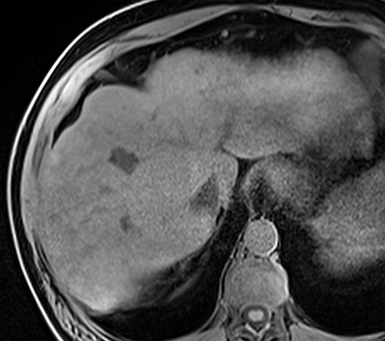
Liver MRI with gadolinium, one level of the liver on seven sequences.
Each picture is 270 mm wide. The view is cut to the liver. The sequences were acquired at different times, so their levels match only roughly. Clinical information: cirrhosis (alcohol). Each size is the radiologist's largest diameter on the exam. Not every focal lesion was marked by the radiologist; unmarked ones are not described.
Image 1 of 7: Pre-contrast T1 with fat suppression. A 15 mm segment 8 lesion is brighter than the liver on pre-contrast T1.
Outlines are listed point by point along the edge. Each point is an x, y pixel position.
Outline of the lesion: (56, 150) (61, 154) (63, 160) (59, 164) (50, 164) (48, 162) (48, 156).
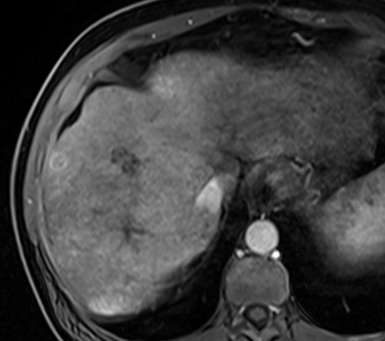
Image 2 of 7: T1 fat-sat after contrast, arterial phase. The lesion is brighter than the liver in the arterial phase. The outline of the lesion runs through (56, 152) (62, 152) (66, 161) (66, 165) (62, 169) (53, 169) (50, 167) (49, 160).
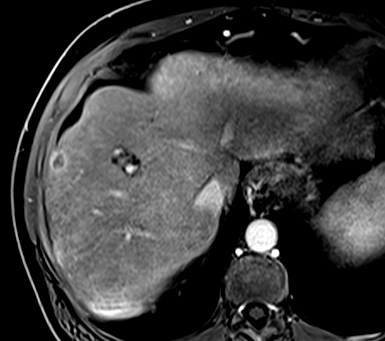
Image 3 of 7: T1 fat-sat after contrast, portal venous phase. The lesion is darker than the liver in the portal venous phase (washout) and is bordered by an enhancing capsule. The outline of the lesion runs through (60, 151) (63, 152) (66, 158) (66, 166) (61, 171) (53, 171) (50, 161) (53, 154).
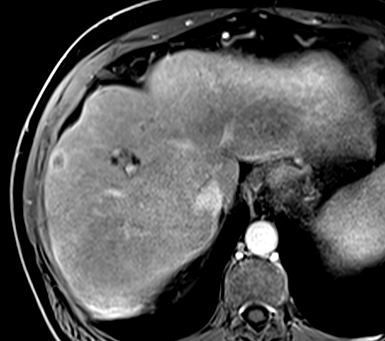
Image 4 of 7: Fat-suppressed T1, delayed phase. The lesion is darker than the liver in the delayed phase (washout) and is bordered by an enhancing capsule. Outline of the lesion: (60, 149) (66, 155) (66, 165) (64, 169) (54, 171) (50, 164) (50, 159) (53, 153).
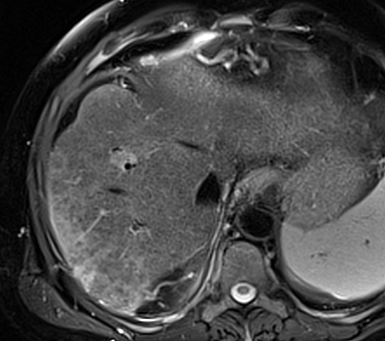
Image 5 of 7: T2 fat-sat. The lesion has nearly the same signal as the liver on T2. Outline of the lesion: (55, 154) (63, 156) (63, 166) (61, 168) (53, 168) (50, 165) (50, 159).
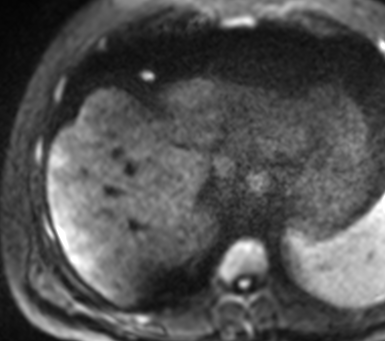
Image 6 of 7: Diffusion-weighted, high b-value, b800. The lesion is hyperintense on high b-value diffusion. Outline of the lesion: (54, 149) (61, 149) (69, 155) (67, 161) (62, 166) (54, 166) (50, 162) (50, 157).
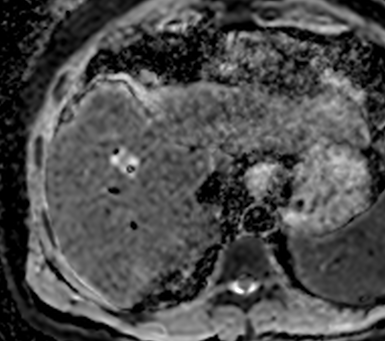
Image 7 of 7: ADC map. The lesion has no correlate on the ADC map.
Major features: arterial phase hyperenhancement, washout and an enhancing capsule. Also recorded: fat in the lesion. LI-RADS category LR-5 (definitely HCC). Diagnosed as hepatocellular carcinoma on imaging.